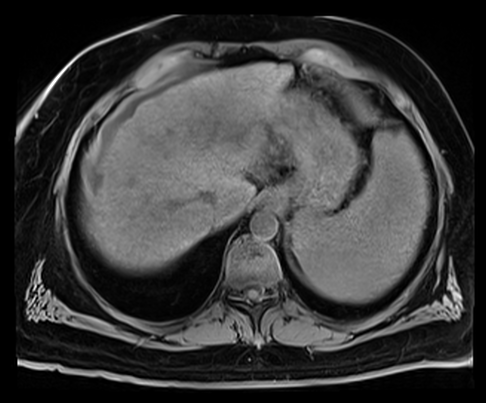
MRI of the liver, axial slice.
Unenhanced T1 fat-sat.
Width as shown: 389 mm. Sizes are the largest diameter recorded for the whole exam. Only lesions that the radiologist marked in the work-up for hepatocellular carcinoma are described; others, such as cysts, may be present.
Impression: No HCC was found on this exam. Background: cirrhosis.